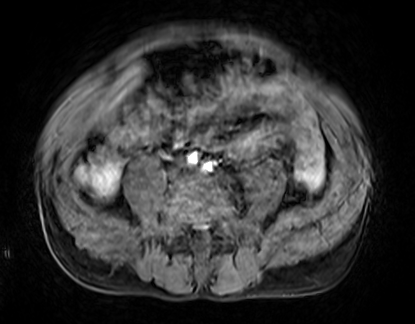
MRI abdomen, liver protocol, transverse image.
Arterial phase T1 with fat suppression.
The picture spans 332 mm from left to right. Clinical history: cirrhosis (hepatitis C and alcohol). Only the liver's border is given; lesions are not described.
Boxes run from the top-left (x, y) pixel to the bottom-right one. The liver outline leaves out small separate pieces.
Bounding box of the liver: (103, 69) to (137, 110).